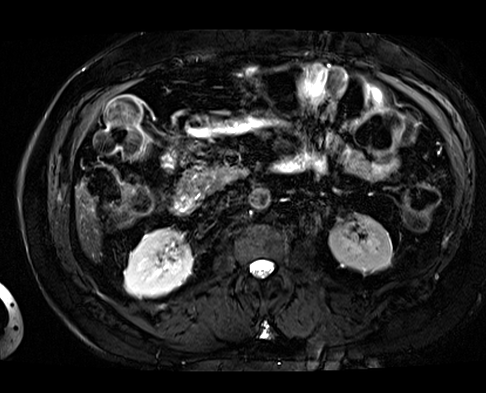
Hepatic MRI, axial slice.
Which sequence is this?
T2 fat-sat.
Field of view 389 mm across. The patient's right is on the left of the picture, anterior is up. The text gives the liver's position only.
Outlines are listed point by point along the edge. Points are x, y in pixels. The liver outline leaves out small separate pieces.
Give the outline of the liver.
The liver's border passes through (81, 188) (84, 188) (92, 198) (96, 207) (95, 215) (101, 225) (100, 244) (104, 256) (100, 263) (94, 262) (90, 258) (81, 244) (78, 233) (79, 209) (75, 198) (75, 191).